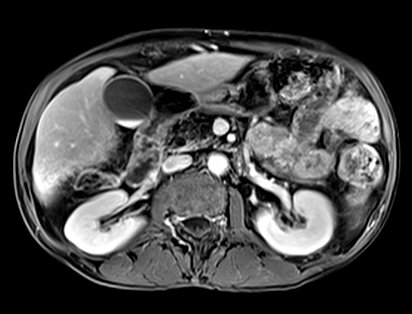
Hepatic MRI, transverse image.
Fat-suppressed T1, delayed phase.
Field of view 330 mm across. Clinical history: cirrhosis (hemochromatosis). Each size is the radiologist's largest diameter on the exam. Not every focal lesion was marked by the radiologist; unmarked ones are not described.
Findings: Observation of 15 mm in segment 5. It shows no washout in the delayed phase and shows no capsule. It is cut away from its widest part here.
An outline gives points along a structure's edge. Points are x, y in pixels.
The outline of the observation runs through 109,130 113,133 113,136 107,140 105,135.
Summary: On the whole exam it was read as LI-RADS category LR-4 (probably HCC). Biopsy showed moderately differentiated hepatocellular carcinoma.